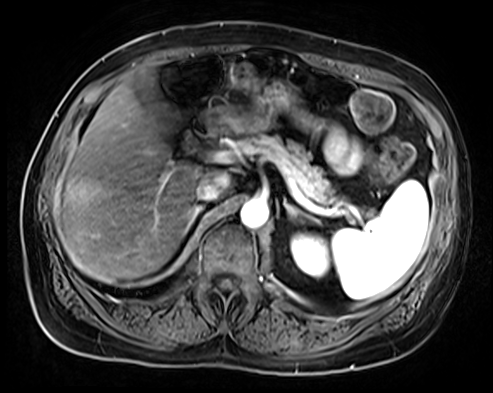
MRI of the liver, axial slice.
Fat-suppressed T1, arterial phase.
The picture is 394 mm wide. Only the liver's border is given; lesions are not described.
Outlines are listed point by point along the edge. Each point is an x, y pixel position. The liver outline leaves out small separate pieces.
The liver's border passes through 124,81 136,91 142,108 157,130 172,142 170,146 171,159 182,162 186,165 199,165 203,171 196,180 194,193 189,200 189,203 192,206 200,206 200,209 185,226 182,235 164,260 146,272 132,277 116,277 105,273 79,256 71,245 66,234 64,218 66,187 81,141 103,102.